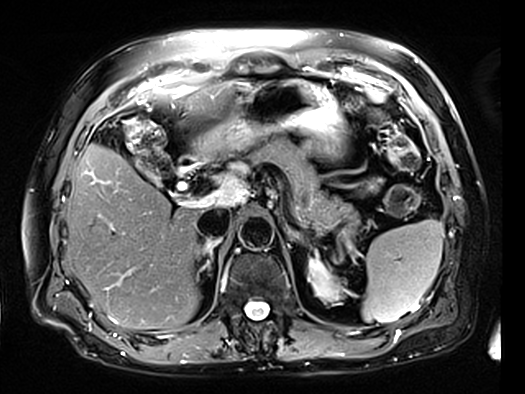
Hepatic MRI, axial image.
T2 fat-sat.
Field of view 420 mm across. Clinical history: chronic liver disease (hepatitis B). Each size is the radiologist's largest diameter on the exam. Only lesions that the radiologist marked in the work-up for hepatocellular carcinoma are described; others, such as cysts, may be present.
IMPRESSION: No HCC was found on this exam.